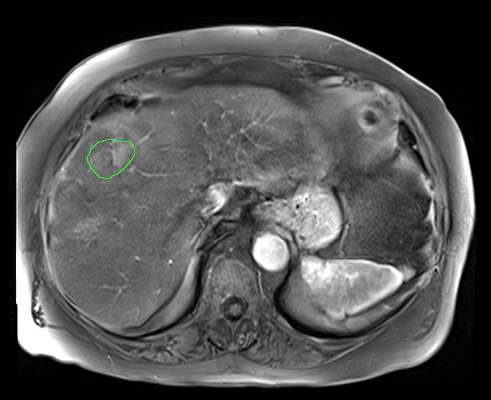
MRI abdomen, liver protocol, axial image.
Fat-suppressed T1, arterial phase.
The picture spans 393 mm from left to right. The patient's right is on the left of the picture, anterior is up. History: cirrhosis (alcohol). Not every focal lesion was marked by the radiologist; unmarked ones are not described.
Findings: 57 mm lesion in segment 8. It enhances more than the liver in the arterial phase. This slice passes off its center.
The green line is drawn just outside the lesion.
IMPRESSION: Reading of the full exam: LI-RADS category LR-5 (definitely HCC). Diagnosed as hepatocellular carcinoma on imaging.